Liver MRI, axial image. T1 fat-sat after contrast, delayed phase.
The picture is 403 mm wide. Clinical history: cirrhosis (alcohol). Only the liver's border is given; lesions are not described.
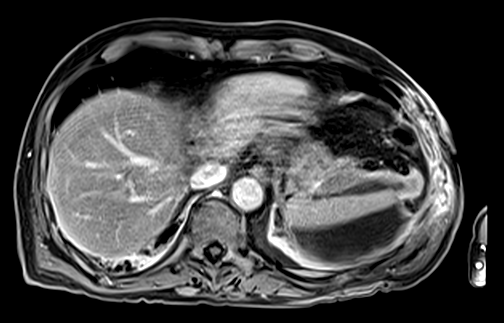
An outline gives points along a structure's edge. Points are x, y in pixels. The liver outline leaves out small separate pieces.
The liver's border passes through (119, 87) (149, 89) (152, 92) (156, 92) (159, 95) (163, 95) (178, 102) (195, 124) (198, 134) (198, 143) (200, 145) (200, 164) (192, 182) (187, 187) (184, 194) (184, 198) (182, 200) (182, 211) (177, 219) (164, 229) (147, 249) (140, 253) (131, 254) (119, 259) (108, 259) (68, 240) (55, 219) (50, 214) (49, 203) (47, 201) (47, 163) (49, 160) (50, 148) (57, 132) (68, 118) (73, 116) (94, 98) (109, 89) (117, 89).